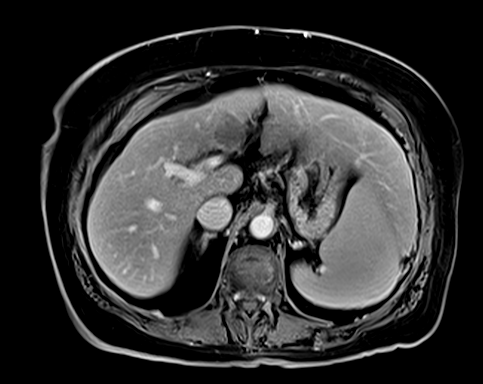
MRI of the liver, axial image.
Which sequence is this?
Fat-suppressed T1, portal venous phase.
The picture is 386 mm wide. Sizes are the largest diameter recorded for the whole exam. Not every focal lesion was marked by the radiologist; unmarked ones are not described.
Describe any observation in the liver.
This image shows a 44 mm observation in segment IV. It washes out in the portal venous phase. The radiologist also recorded an enhancing capsule in the portal venous phase.
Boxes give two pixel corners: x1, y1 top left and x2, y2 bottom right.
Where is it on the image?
The observation lies within x1=213 y1=111 x2=243 y2=150.
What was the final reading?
On the whole exam it was read as LR-5, definitely HCC. Diagnosed as hepatocellular carcinoma on imaging.